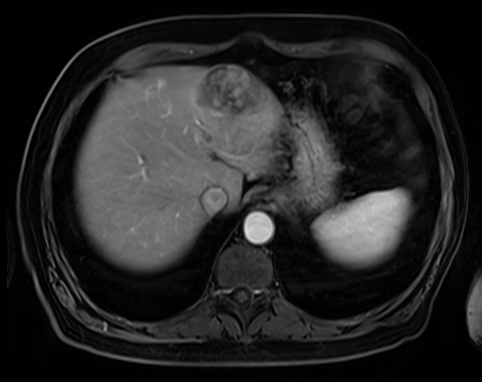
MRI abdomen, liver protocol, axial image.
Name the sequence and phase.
Fat-suppressed T1, arterial phase.
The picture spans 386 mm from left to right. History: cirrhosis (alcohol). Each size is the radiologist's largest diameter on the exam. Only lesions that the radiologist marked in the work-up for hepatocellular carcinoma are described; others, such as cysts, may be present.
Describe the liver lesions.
There is a 62 mm observation in segments 2 and 3. It is darker than the liver in the arterial phase. Arterial phase hyperenhancement was recorded for this lesion but is not obvious on this image.
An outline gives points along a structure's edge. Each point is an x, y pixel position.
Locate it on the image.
Outline of the observation: 219,65 231,65 239,67 265,85 267,90 267,99 260,110 251,114 227,113 208,109 196,101 194,97 196,85 205,73.
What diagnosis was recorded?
On the whole exam it was read as LR-5 (definitely HCC). Diagnosed as hepatocellular carcinoma on imaging.